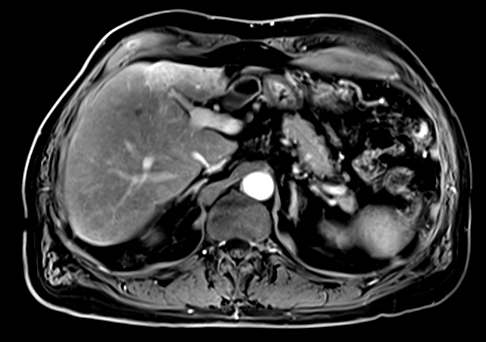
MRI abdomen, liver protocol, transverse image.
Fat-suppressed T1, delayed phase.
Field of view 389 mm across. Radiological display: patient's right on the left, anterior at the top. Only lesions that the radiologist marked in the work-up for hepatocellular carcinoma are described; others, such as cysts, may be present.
Summary: This patient had no HCC. The liver is cirrhotic.